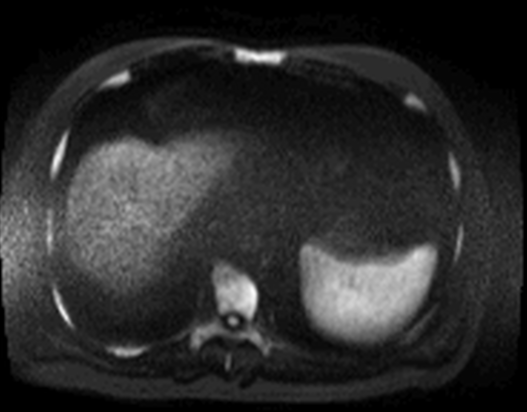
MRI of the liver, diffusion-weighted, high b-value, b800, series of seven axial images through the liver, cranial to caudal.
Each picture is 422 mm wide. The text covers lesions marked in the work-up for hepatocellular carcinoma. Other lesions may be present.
Image 1
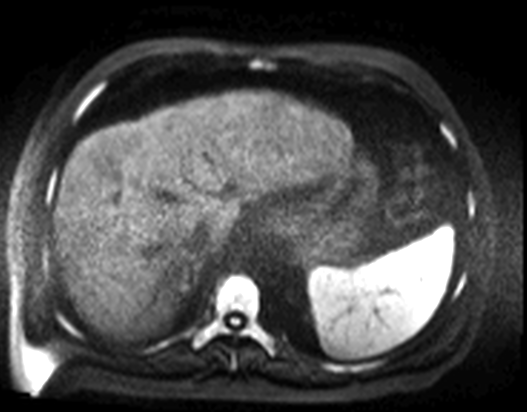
Image 2
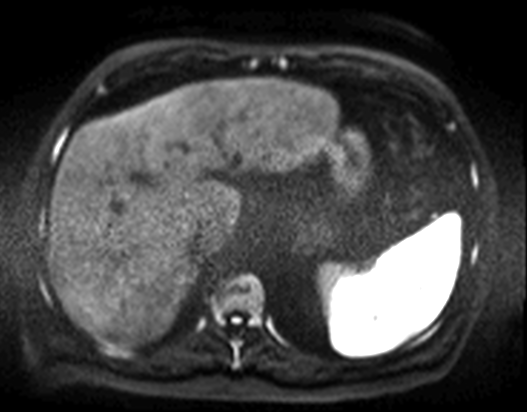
Image 3
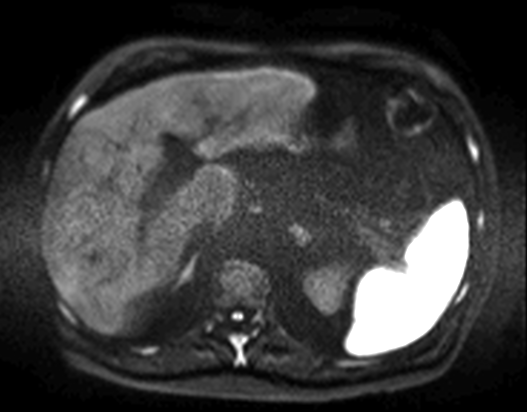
Image 4
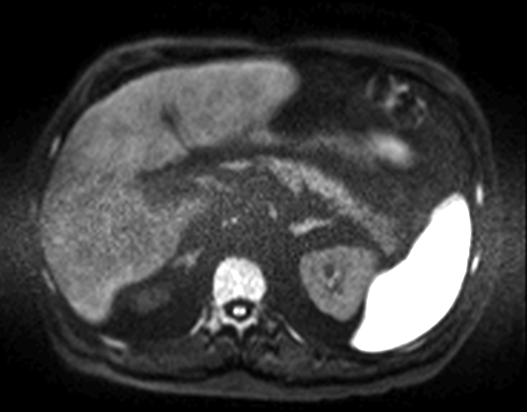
Image 5
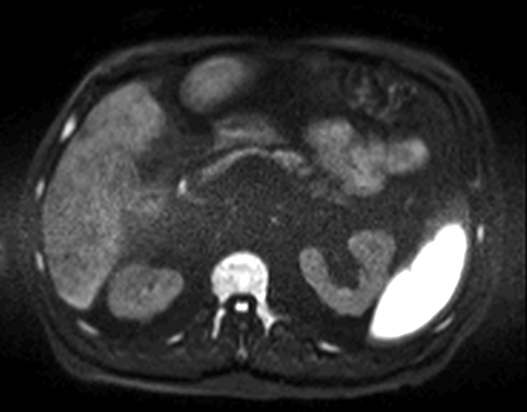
Image 6
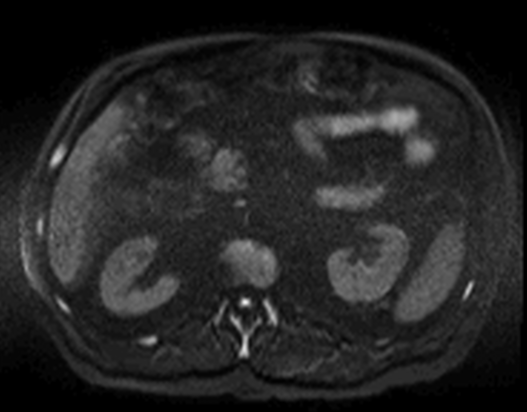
Image 7
- Impression: This patient had no HCC. Background: cirrhosis.